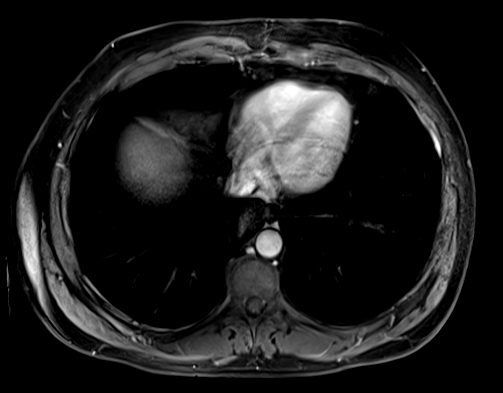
Liver MRI, axial slice.
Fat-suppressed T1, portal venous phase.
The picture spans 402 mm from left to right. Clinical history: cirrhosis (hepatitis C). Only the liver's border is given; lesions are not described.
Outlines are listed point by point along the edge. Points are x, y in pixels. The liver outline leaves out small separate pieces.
Liver outline: 142,117 157,118 172,126 185,140 187,146 188,163 187,182 185,188 179,197 162,207 151,207 134,200 124,190 118,176 118,146 126,130 135,121.